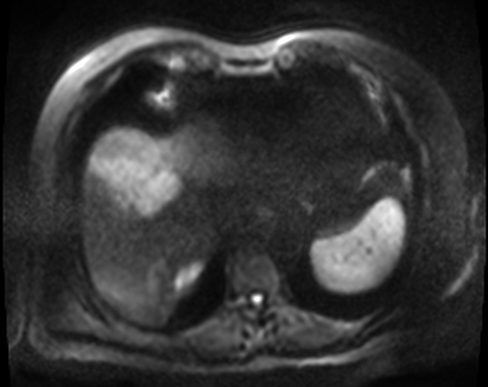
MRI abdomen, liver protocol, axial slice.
DWI at high b-value (b = 800 s/mm²).
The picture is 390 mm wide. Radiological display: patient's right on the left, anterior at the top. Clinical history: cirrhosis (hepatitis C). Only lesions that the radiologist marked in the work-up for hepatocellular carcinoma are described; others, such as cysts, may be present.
Reading: 70 mm observation in segment VIII. It is brighter than the liver on high b-value diffusion.
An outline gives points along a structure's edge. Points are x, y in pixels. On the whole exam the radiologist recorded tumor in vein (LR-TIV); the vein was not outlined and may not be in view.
The outline of the observation runs through 147,149 154,149 165,164 171,164 181,180 177,197 155,215 143,215 132,204 115,202 107,183 90,166 94,159 134,160.
Impression: Recorded as hepatocellular carcinoma.